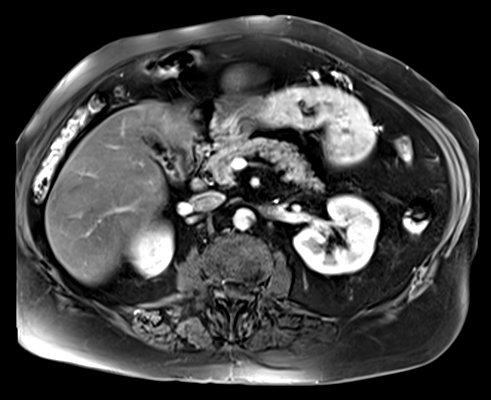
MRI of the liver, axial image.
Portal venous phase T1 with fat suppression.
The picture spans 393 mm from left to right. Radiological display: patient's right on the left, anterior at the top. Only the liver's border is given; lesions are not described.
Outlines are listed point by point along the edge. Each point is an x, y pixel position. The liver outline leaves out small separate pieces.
Liver outline: (180, 99) (184, 99) (192, 107) (198, 123) (199, 136) (201, 138) (201, 160) (199, 162) (199, 171) (194, 177) (190, 178) (174, 177) (171, 174) (170, 175) (173, 183) (173, 192) (171, 197) (167, 200) (159, 214) (144, 226) (130, 244) (125, 252) (122, 267) (110, 285) (104, 290) (95, 290) (67, 269) (64, 264) (58, 260) (50, 246) (46, 232) (46, 216) (47, 205) (52, 191) (53, 172) (64, 158) (77, 147) (80, 141) (104, 120) (112, 118) (128, 108) (147, 102) (166, 102) (177, 101). A separate part of the liver in this plane: (248, 63) (256, 63) (263, 68) (263, 79) (256, 80) (254, 82) (242, 83) (232, 89) (226, 88) (222, 83) (226, 69).